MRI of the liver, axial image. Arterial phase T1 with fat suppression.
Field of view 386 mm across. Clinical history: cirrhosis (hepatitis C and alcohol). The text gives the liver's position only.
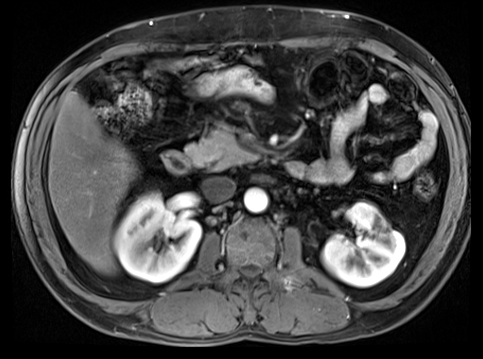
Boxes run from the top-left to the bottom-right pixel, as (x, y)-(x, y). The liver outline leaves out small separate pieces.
Bounding box of the liver: (52, 95)-(133, 272).